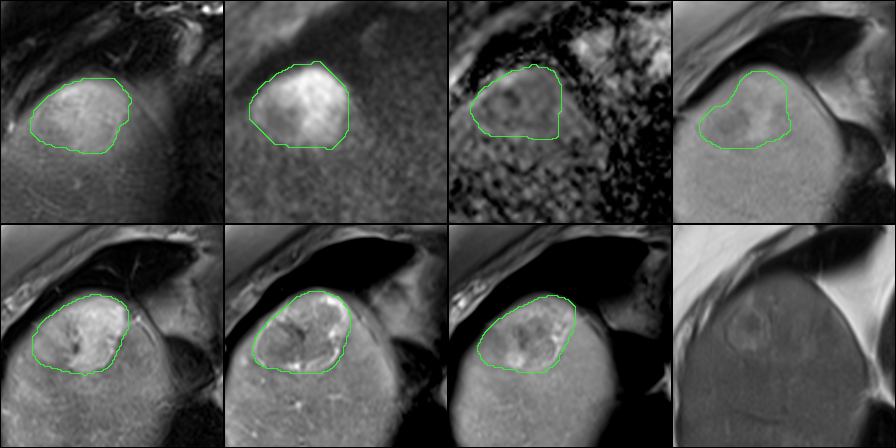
Hepatic MRI with gadolinium, a panel of eight enlarged axial views of the same region.
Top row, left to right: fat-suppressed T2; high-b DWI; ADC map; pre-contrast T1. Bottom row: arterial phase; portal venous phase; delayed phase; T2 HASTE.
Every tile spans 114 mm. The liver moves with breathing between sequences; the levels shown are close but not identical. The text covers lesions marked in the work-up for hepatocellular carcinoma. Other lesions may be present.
Description: This image shows a 57 mm segment VIII observation. It has high signal on T2. It is hyperintense on high b-value diffusion. It can be seen on the ADC map. It is about isointense to the liver on pre-contrast T1. It is hyperenhancing in the arterial phase. It washes out in the portal venous phase and is bordered by an enhancing capsule. It washes out in the delayed phase.
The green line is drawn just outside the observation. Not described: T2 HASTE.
Conclusion: Observation of 57 mm in segment VIII. Major LI-RADS features recorded: arterial phase hyperenhancement, washout and an enhancing capsule. Further features on the exam: mosaic architecture and fat in the lesion. LR-5 (definitely HCC). HCC by imaging criteria.